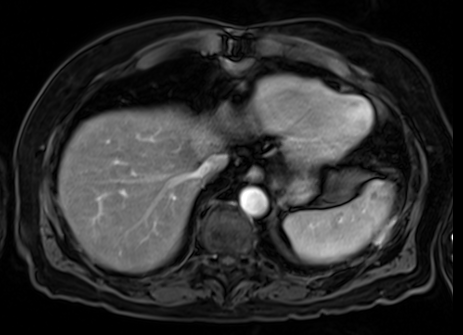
MRI abdomen, liver protocol, transverse image.
Arterial phase T1 with fat suppression.
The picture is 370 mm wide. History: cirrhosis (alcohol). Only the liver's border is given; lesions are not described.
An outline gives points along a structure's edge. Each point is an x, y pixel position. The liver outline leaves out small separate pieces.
The liver's border passes through 126,108 164,108 184,110 195,116 206,117 218,121 227,121 228,127 227,142 218,161 203,177 195,190 192,202 191,223 180,247 164,262 148,268 113,267 96,262 82,245 77,235 69,225 57,198 56,180 58,166 65,148 80,123 84,120 98,117 104,113 111,113.